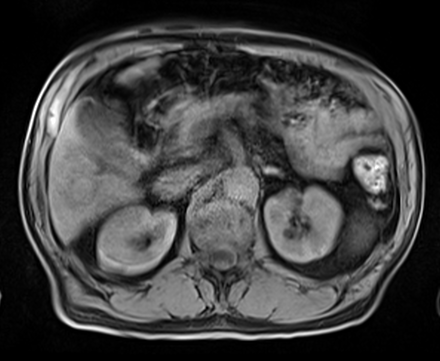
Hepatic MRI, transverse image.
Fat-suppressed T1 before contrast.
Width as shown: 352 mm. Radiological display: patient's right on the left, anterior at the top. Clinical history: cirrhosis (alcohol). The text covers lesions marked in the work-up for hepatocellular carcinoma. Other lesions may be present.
- Findings: This image shows a lesion of 30 mm in segment 5. It has nearly the same signal as the liver on pre-contrast T1. This slice passes off its center.
- Impression: Reading of the full exam: LR-5 (definitely HCC). HCC by imaging criteria.